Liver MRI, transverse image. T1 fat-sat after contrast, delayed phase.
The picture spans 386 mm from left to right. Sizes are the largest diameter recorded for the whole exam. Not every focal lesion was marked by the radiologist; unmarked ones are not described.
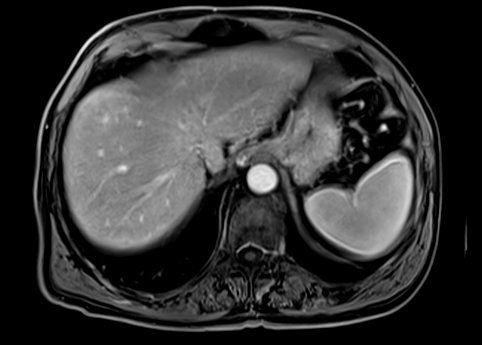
Conclusion: No hepatocellular carcinoma was diagnosed in this patient. The liver is cirrhotic.